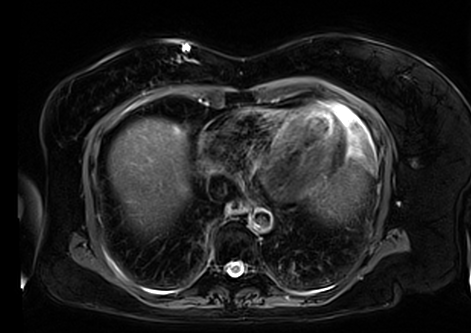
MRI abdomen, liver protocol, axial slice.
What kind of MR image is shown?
Fat-suppressed T2.
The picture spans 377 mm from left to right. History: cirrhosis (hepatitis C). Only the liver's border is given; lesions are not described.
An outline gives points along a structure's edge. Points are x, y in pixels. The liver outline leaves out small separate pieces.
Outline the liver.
Liver outline: (143, 121) (163, 121) (178, 127) (184, 133) (184, 140) (186, 142) (184, 148) (186, 150) (186, 156) (190, 166) (189, 199) (171, 223) (163, 231) (157, 234) (146, 234) (141, 231) (129, 217) (126, 206) (120, 196) (120, 191) (117, 188) (112, 174) (112, 153) (121, 135) (132, 125). Another part of it: (345, 165) (356, 165) (369, 175) (369, 186) (363, 201) (355, 210) (344, 216) (337, 216) (327, 211) (314, 208) (312, 206) (312, 201) (321, 197) (341, 177).